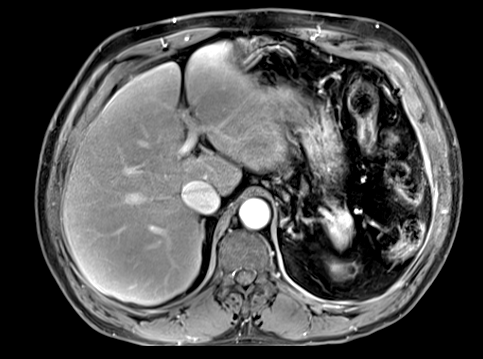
Liver MRI, axial slice.
Portal venous phase T1 with fat suppression.
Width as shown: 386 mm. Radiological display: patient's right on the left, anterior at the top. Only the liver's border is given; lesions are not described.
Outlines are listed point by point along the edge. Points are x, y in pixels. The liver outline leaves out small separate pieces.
The outline of the liver runs through 211,48 219,48 225,51 230,69 241,80 280,109 275,129 273,153 268,160 260,165 252,165 243,161 238,162 234,167 238,172 238,177 225,192 222,192 212,180 199,175 190,175 181,183 178,190 178,203 195,217 198,232 196,265 192,276 185,284 175,292 153,300 141,300 114,294 105,290 92,278 73,246 67,213 67,197 72,177 89,136 100,118 121,94 147,76 168,66 174,66 176,70 176,90 173,106 187,115 192,104 190,65 195,57.